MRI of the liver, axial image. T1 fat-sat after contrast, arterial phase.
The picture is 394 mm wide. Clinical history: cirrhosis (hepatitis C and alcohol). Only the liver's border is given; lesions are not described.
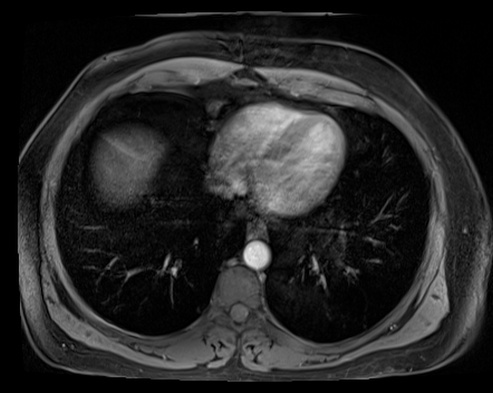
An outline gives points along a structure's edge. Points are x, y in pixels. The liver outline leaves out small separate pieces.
Liver outline: 121,133 135,133 154,136 160,148 160,169 154,183 142,197 130,204 120,204 111,198 104,184 103,168 101,165 108,142 113,137.